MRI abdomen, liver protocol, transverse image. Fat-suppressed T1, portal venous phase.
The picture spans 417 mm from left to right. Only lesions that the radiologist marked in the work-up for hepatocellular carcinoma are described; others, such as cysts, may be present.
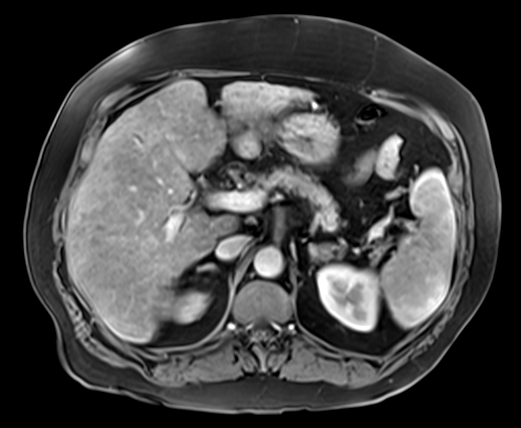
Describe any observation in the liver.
17 mm observation in segment 6. It has nearly the same signal as the liver in the portal venous phase. An enhancing capsule in the portal venous phase was recorded for this lesion. Washout in the portal venous phase was recorded for this lesion and is subtle at most on this image. Observation of 25 mm in segment 3. It is brighter than the liver in the portal venous phase. An enhancing capsule in the portal venous phase was recorded for this lesion. Washout in the portal venous phase was recorded for this lesion but is not obvious on this image.
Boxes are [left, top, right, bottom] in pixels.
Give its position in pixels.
Position of the observation in segment 6: [143, 232, 156, 249]. The observation in segment 3 lies within [234, 134, 260, 158].
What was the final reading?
Whole exam. The observation in segment 6: LR-5, HCC by imaging. The observation in segment 3: LR-5, HCC by imaging.